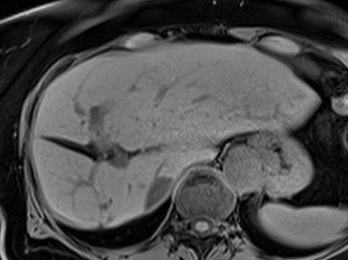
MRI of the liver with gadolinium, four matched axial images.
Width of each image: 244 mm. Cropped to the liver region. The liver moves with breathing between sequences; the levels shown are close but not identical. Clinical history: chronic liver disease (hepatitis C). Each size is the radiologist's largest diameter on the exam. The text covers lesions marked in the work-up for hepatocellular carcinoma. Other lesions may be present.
Image 1 of 4: Fat-suppressed T1 before contrast.
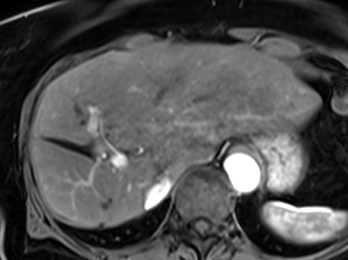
Image 2 of 4: Fat-suppressed T1, arterial phase.
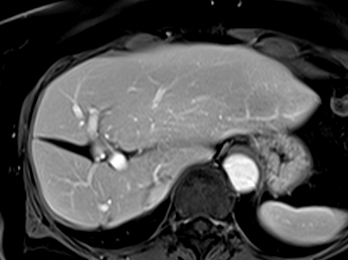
Image 3 of 4: Fat-suppressed T1, portal venous phase.
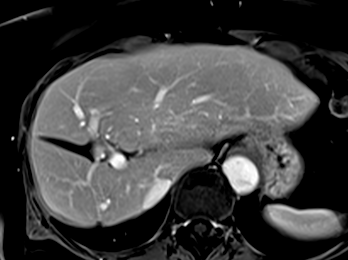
Image 4 of 4: Fat-suppressed T1, delayed phase.
This patient had no HCC.